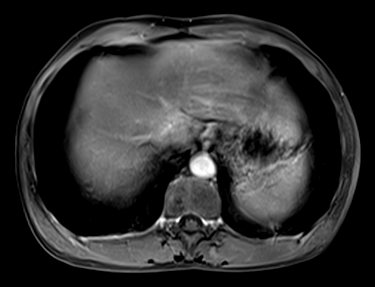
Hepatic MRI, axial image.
Delayed phase T1 with fat suppression.
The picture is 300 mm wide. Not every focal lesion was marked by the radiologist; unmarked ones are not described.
Findings: There is a 1.0 cm segment 7 observation. It washes out in the delayed phase.
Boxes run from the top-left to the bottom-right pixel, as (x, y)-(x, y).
Bounding box of the observation: (86, 179)-(94, 189).
Impression: Reading of the full exam: LI-RADS LR-5. Diagnosed as hepatocellular carcinoma on imaging.